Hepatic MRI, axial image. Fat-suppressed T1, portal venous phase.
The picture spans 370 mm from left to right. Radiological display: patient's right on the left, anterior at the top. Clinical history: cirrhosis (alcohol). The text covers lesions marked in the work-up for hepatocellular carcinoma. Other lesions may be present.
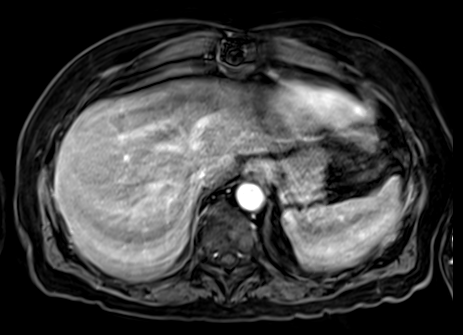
- Findings: Lesion in segments 2 and 4. It is partly darker than the liver in the portal venous phase (subtle washout) and is bordered by an enhancing capsule. This slice passes off its center.
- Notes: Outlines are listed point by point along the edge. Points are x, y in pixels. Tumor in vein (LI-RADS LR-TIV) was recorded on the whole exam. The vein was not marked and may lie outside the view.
- Position: Outline of the lesion: 214,126 219,129 222,135 223,144 220,145 214,154 210,157 206,157 194,152 189,144 193,135 201,127 206,128.
- Impression: Tissue diagnosis: well differentiated HCC.